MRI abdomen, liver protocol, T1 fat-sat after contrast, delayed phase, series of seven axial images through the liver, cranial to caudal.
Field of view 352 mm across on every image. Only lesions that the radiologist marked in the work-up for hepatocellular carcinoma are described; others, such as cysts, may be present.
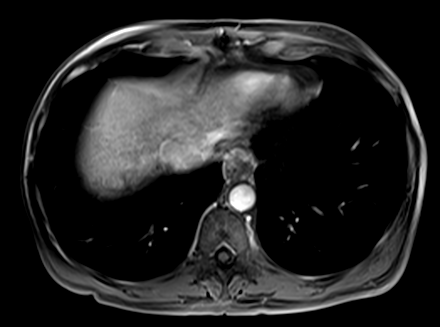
Image 1
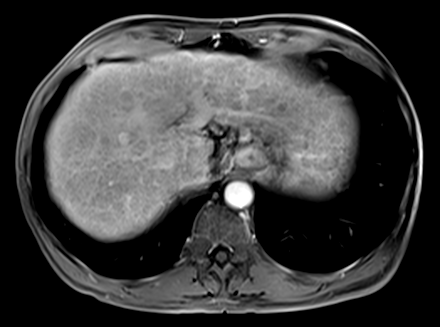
Image 2: A lesion of 17 mm in segment 1 has nearly the same signal as the liver in the delayed phase.
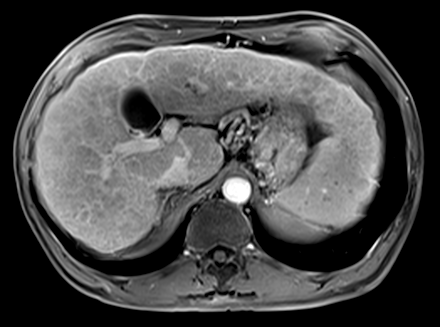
Image 3: A 15 mm segment 7 lesion washes out in the delayed phase and is bordered by an enhancing capsule.
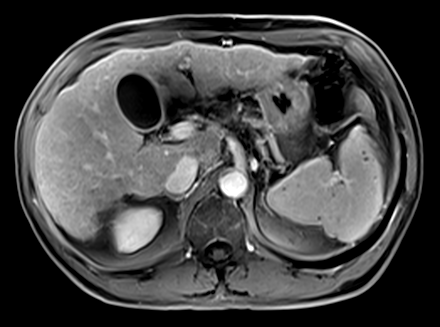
Image 4
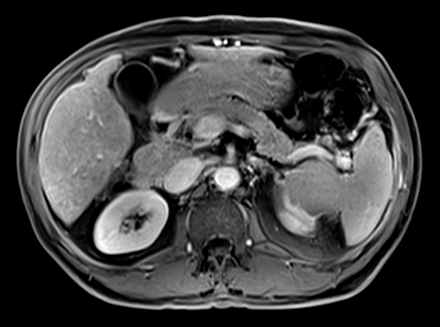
Image 5
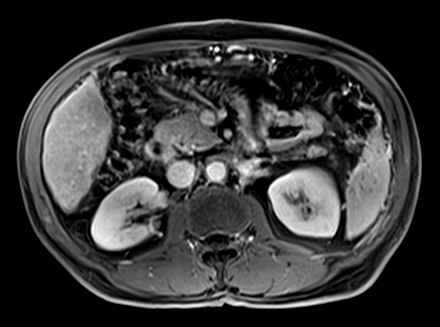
Image 6
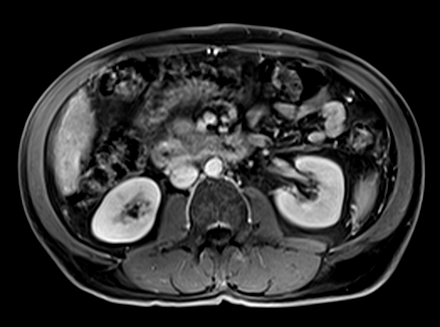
Image 7
IMPRESSION: Marked on the whole exam (two): 17 mm lesion in segment 1, LR-5, HCC by imaging; 15 mm lesion in segment 7, LR-5, HCC by imaging. Recorded pattern: multiple tumors; Barcelona criteria: early stage. Background: cirrhosis. The radiologist recorded moderate cirrhotic distortion, a nodular contour and varices as a sign of portal hypertension.